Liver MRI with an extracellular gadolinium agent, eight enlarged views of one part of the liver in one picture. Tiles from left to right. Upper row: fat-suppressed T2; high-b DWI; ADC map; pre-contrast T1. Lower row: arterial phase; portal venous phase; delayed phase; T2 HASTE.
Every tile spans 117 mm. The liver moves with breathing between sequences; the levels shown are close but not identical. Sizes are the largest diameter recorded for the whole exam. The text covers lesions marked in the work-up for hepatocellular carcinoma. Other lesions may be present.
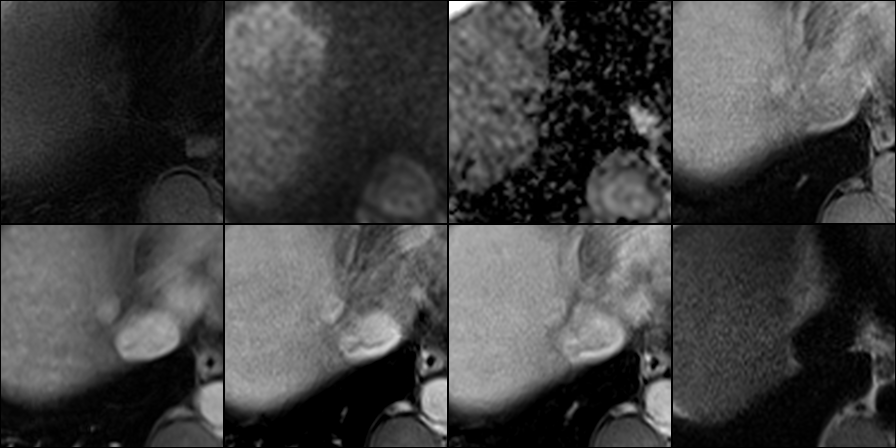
There is a 1.6 cm lesion in segment VIII. It is brighter than the liver on pre-contrast T1. It is hyperintense in the arterial phase. It is brighter than the liver in the portal venous phase. It is about isointense to the liver in the delayed phase and is bordered by an enhancing capsule. It has no correlate on T2. Washout was recorded for this lesion and is subtle at most on these views.
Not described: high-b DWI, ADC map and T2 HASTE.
Major LI-RADS features recorded: arterial phase hyperenhancement, washout and an enhancing capsule. LI-RADS LR-5. Diagnosed as hepatocellular carcinoma on imaging.